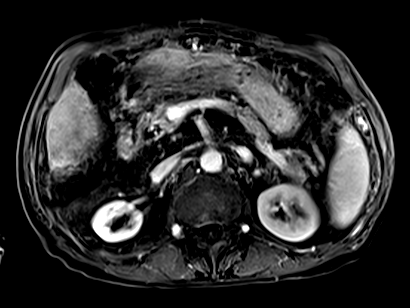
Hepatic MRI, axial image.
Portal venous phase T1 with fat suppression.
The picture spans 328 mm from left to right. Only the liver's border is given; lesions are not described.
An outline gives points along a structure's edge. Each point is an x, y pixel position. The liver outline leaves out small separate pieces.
The outline of the liver runs through (72, 83) (76, 83) (84, 90) (92, 105) (93, 113) (96, 118) (96, 146) (80, 163) (75, 165) (56, 165) (50, 169) (47, 135) (48, 121) (50, 119) (51, 110) (56, 102). A separate part of the liver in this plane: (158, 49) (175, 50) (177, 52) (184, 52) (191, 55) (197, 55) (200, 53) (222, 53) (230, 58) (232, 64) (228, 67) (220, 68) (198, 68) (187, 71) (179, 76) (171, 77) (160, 77) (155, 68) (140, 68) (138, 70) (133, 70) (136, 64) (144, 56).